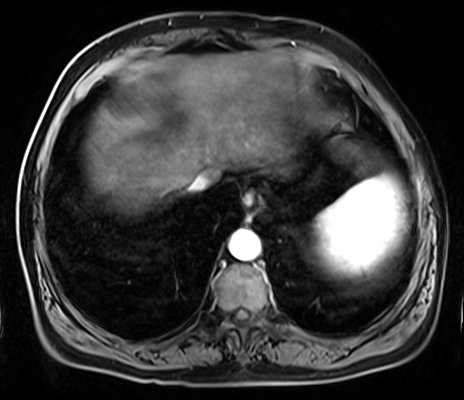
MRI abdomen, liver protocol, T1 fat-sat after contrast, arterial phase, seven axial slices through the liver from superior to inferior.
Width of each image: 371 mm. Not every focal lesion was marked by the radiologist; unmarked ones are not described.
(1/7)
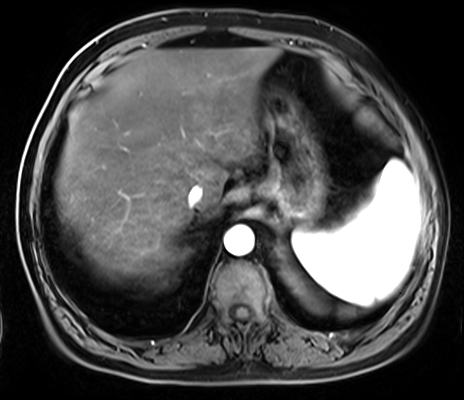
(2/7)
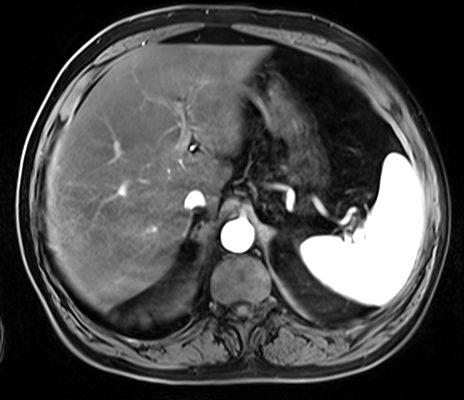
(3/7)
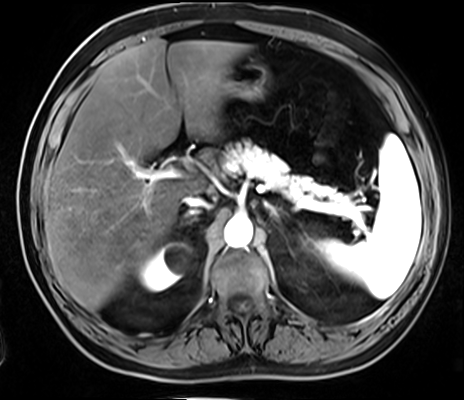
(4/7)
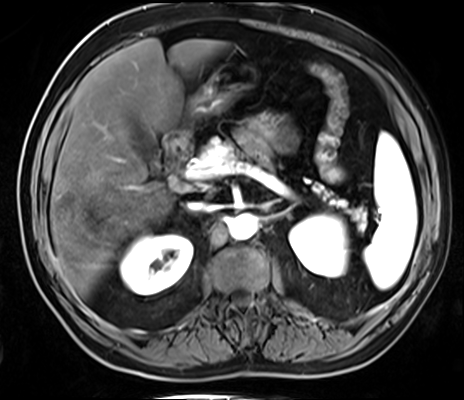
(5/7)
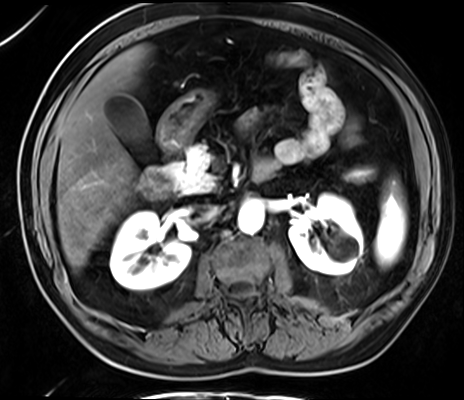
(6/7)
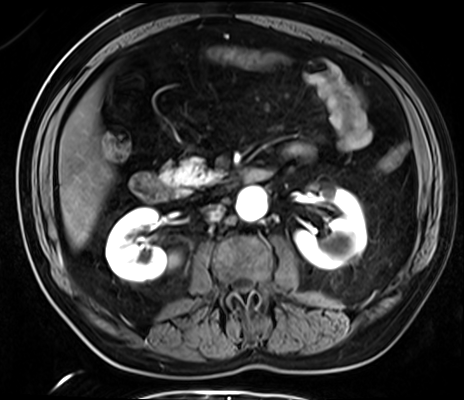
(7/7)
- Impression: This patient had no HCC. The liver is cirrhotic.